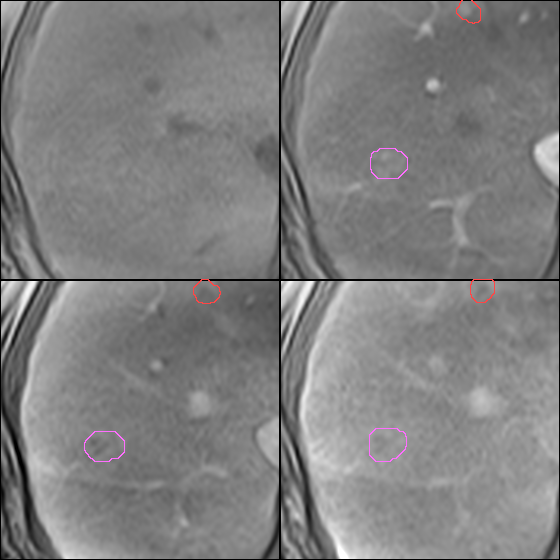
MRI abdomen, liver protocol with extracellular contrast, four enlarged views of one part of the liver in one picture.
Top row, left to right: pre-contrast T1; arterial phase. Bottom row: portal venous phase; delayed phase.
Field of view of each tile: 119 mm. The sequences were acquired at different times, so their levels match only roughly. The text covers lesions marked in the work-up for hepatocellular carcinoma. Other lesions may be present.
There is an 18 mm segment VII lesion. It is hyperintense in the arterial phase. It is partly darker than the liver in the portal venous phase (subtle washout). It shows subtle washout in the delayed phase. It has no correlate on pre-contrast T1. The radiologist also recorded an enhancing capsule.
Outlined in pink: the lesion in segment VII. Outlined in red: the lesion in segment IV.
Major features: arterial phase hyperenhancement, washout and an enhancing capsule. LR-5, definitely HCC. HCC by imaging criteria. A further lesion of 12 mm in segment IV is also in view (LR-5, HCC by imaging).